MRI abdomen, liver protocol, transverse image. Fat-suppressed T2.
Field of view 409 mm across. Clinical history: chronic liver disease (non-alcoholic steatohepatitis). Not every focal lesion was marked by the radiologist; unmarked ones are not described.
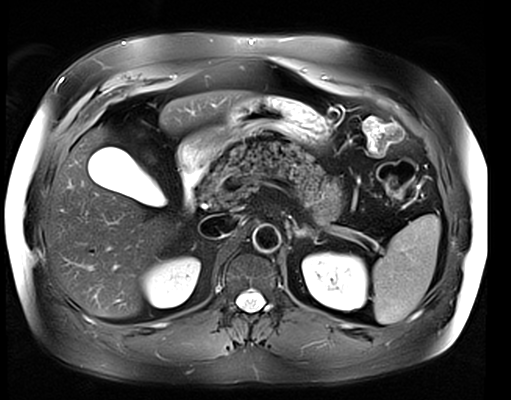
- Impression: No hepatocellular carcinoma was diagnosed in this patient.
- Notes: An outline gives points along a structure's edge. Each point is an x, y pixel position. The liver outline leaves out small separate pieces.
The outline of the liver runs through (97, 127) (103, 127) (105, 129) (106, 136) (85, 159) (86, 176) (89, 180) (89, 185) (95, 190) (102, 191) (109, 195) (119, 196) (138, 206) (142, 210) (141, 220) (144, 223) (151, 220) (157, 220) (167, 227) (167, 236) (164, 237) (147, 262) (139, 270) (138, 301) (136, 306) (131, 311) (127, 312) (101, 312) (94, 311) (83, 306) (61, 280) (51, 262) (50, 256) (50, 245) (48, 243) (48, 198) (50, 196) (51, 189) (56, 176) (70, 154). A separate part of the liver in this plane: (214, 90) (247, 90) (253, 93) (234, 100) (214, 117) (197, 125) (188, 126) (180, 131) (167, 128) (162, 123) (162, 117) (170, 101).